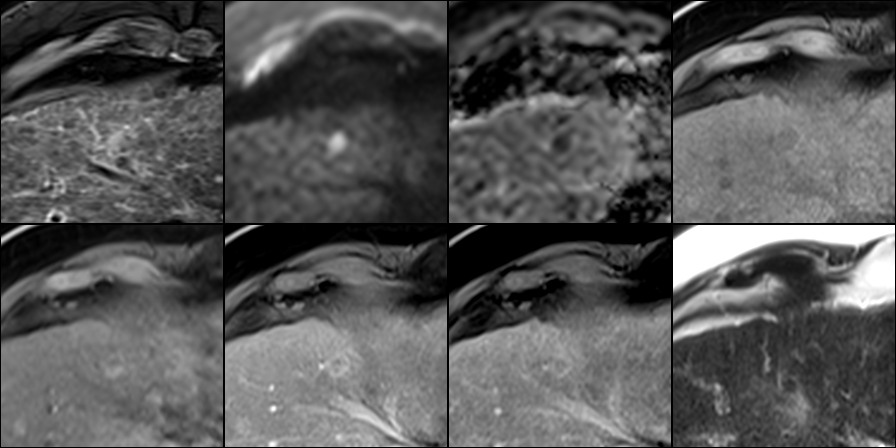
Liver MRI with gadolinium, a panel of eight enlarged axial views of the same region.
Top row, left to right: fat-suppressed T2; high-b DWI; ADC map; pre-contrast T1. Bottom row: arterial phase; portal venous phase; delayed phase; T2 HASTE.
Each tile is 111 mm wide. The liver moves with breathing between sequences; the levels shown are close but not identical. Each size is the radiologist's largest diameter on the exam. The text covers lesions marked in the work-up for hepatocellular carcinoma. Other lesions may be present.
FINDINGS: A lesion of 1.2 cm in segment 4 is seen. It is brighter than the liver on T2. It has high signal on high b-value diffusion. It is dark on the ADC map. It is darker than the liver on pre-contrast T1. It shows arterial phase hyperenhancement. It has nearly the same signal as the liver in the portal venous phase and is bordered by an enhancing capsule. It has nearly the same signal as the liver in the delayed phase. Washout was recorded for this lesion and is subtle at most on these views. It restricts diffusion: bright at high b-value and dark on the ADC map.
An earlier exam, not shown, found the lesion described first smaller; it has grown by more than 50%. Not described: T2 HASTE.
Impression: 1.2 cm segment 4 lesion. LI-RADS LR-5. HCC by imaging criteria. Another marked finding is a 9 mm lesion in segment 8 (LR-3, presumed dysplastic nodule).